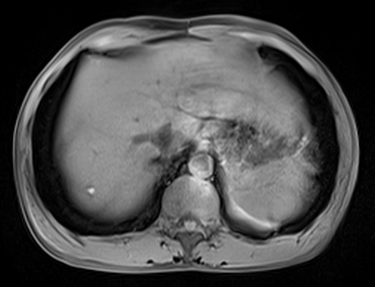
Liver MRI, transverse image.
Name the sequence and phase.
Pre-contrast T1 with fat suppression.
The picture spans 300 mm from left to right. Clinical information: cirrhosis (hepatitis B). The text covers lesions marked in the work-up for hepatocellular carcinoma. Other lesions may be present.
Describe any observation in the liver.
This image shows an observation of 10 mm in segment 7. It is hyperintense on pre-contrast T1.
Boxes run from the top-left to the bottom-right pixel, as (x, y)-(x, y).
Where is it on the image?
Position of the observation: (86, 185)-(94, 194).
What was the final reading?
With all sequences, the radiologist's category is LI-RADS LR-5. Diagnosed as hepatocellular carcinoma on imaging.